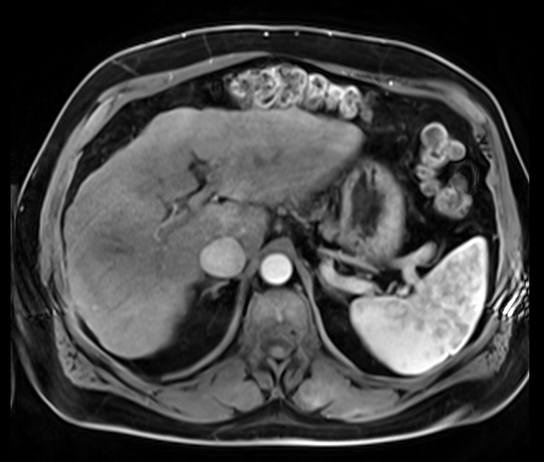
MRI abdomen, liver protocol, axial image.
T1 fat-sat after contrast, arterial phase.
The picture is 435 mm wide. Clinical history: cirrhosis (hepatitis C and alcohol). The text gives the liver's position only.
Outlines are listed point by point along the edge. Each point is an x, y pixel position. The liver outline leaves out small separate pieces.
The liver's border passes through 177,112 218,112 236,116 300,115 353,128 357,130 359,138 340,160 304,187 292,194 268,200 247,199 217,191 211,186 205,162 199,158 193,159 189,163 190,188 180,196 164,199 160,208 161,214 178,214 198,203 217,207 232,206 260,213 263,216 261,232 251,253 229,233 218,233 209,239 196,256 202,278 192,279 186,285 187,304 173,321 166,339 149,352 125,353 107,345 80,307 69,268 67,217 83,184 95,172 128,150 156,122.